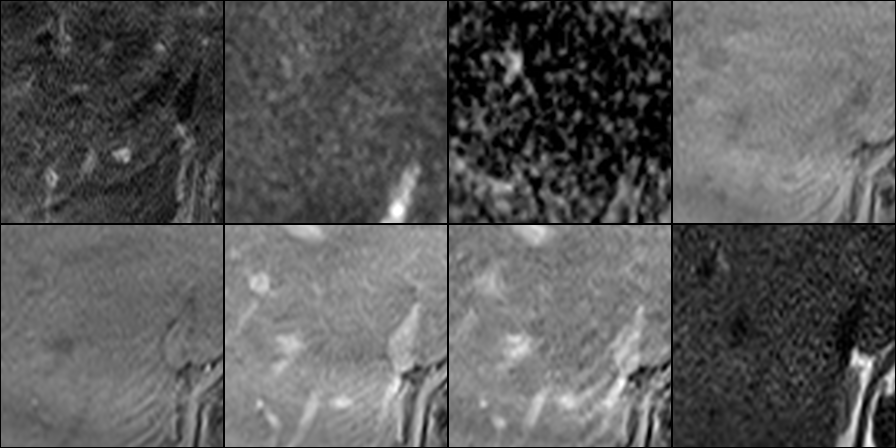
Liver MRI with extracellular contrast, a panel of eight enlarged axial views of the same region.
Top row, left to right: T2 with incomplete fat suppression; high-b DWI; ADC map; pre-contrast T1. Bottom row: arterial phase; portal venous phase; delayed phase; T2 HASTE.
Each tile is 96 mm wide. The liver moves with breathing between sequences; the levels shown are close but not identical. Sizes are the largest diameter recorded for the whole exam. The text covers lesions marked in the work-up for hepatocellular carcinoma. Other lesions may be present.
Conclusion: This patient had no HCC. Background: cirrhosis.